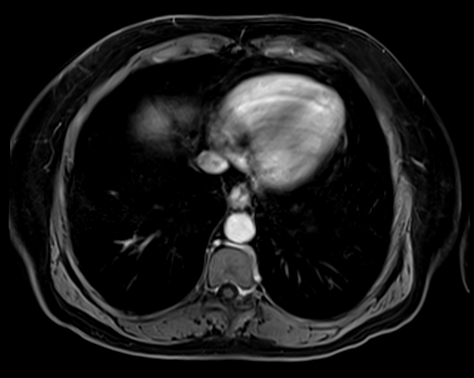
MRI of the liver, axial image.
Portal venous phase T1 with fat suppression.
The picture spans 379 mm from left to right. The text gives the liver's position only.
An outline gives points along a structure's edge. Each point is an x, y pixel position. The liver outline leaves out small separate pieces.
Liver outline: (162, 105) (178, 105) (180, 107) (191, 108) (196, 111) (197, 118) (188, 128) (181, 129) (172, 137) (154, 137) (143, 132) (141, 130) (141, 118) (144, 112) (148, 108) (160, 107).